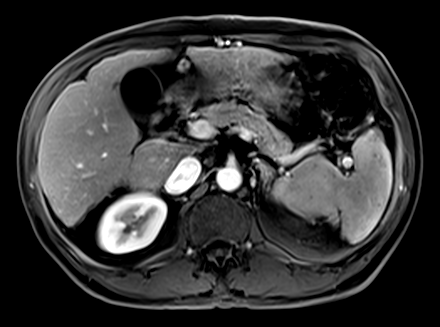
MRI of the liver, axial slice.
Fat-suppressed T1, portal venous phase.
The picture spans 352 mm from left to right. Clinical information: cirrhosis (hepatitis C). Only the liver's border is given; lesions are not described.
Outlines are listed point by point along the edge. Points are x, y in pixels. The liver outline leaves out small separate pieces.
Liver outline: (146, 48) (159, 48) (176, 56) (163, 61) (143, 61) (131, 68) (123, 76) (123, 111) (133, 124) (136, 124) (155, 136) (167, 136) (171, 139) (178, 139) (180, 141) (194, 141) (199, 145) (201, 153) (200, 155) (192, 155) (180, 167) (177, 175) (170, 180) (162, 190) (139, 190) (126, 183) (122, 184) (88, 219) (76, 225) (67, 225) (67, 223) (55, 211) (42, 182) (42, 143) (44, 141) (45, 128) (49, 124) (49, 121) (62, 99) (65, 98) (67, 92) (73, 85) (86, 79) (101, 65) (110, 60) (128, 52) (134, 52) (136, 50) (143, 50). Another part of it: (191, 48) (267, 50) (284, 57) (257, 61) (239, 71) (235, 71) (225, 81) (219, 81) (217, 79) (213, 79) (190, 59) (188, 51).